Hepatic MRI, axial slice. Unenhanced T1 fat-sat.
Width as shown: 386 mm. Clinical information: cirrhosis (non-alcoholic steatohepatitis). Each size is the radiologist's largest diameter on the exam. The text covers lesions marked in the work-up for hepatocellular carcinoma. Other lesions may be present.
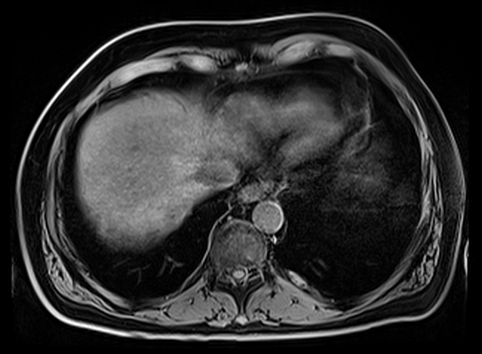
A lesion of 9 mm in segment 8 is seen. It is slightly brighter than the liver on pre-contrast T1. This slice passes off its center. This image shows a 12 mm segment 4 lesion. It is darker than the liver on pre-contrast T1. It is cut away from its widest part here. Whole exam. The lesion in segment 8: LR-3, presumed dysplastic nodule. The lesion in segment 4: LR-5, HCC by imaging.